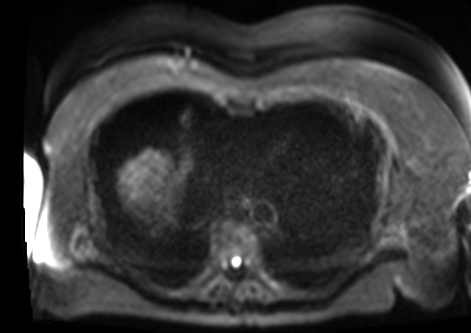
Liver MRI, diffusion-weighted, high b-value, b800, seven axial slices through the liver from superior to inferior.
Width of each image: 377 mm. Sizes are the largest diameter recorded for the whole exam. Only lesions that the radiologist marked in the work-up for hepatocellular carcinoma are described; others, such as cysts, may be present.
(1/7)
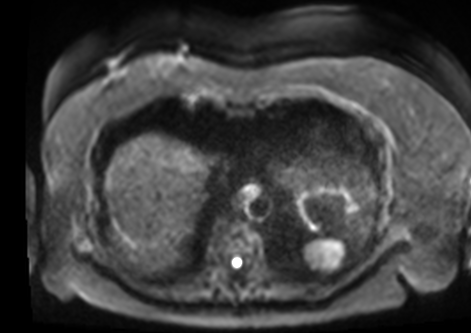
(2/7)
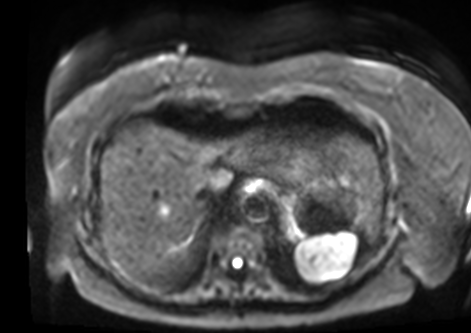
(3/7) A 16 mm observation in segment 8 is hyperintense on high b-value diffusion.
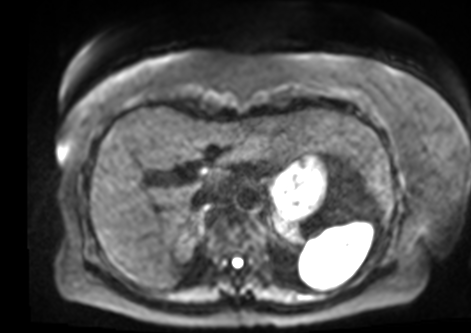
(4/7)
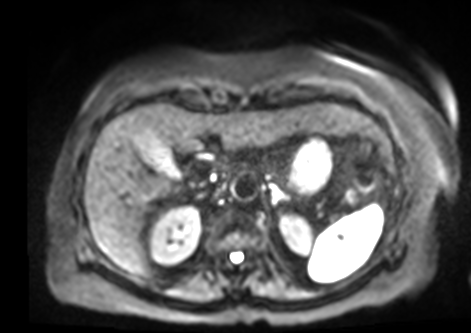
(5/7)
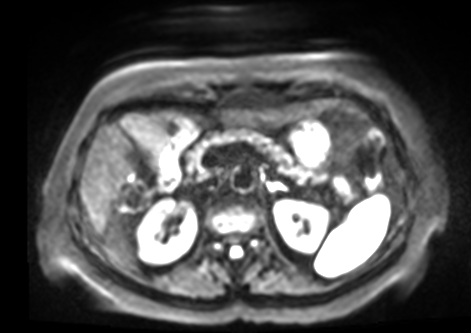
(6/7)
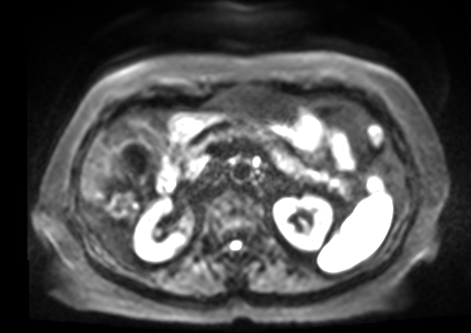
(7/7)
IMPRESSION: One lesion marked on this exam: 16 mm segment 8 observation, recorded as HCC. Recorded pattern: single tumor; Barcelona criteria: very early stage. The liver is cirrhotic. The radiologist recorded mild cirrhotic distortion.